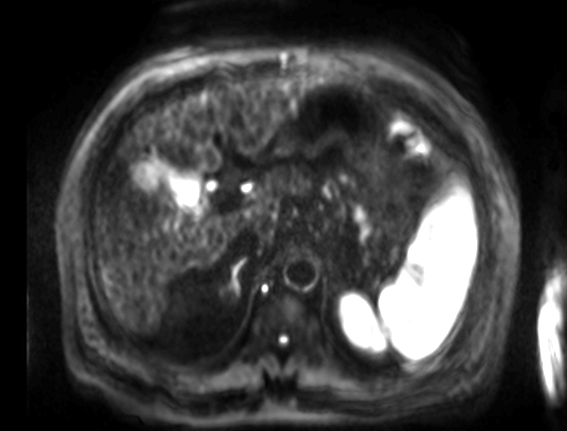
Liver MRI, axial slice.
DWI at high b-value (b = 600 s/mm²).
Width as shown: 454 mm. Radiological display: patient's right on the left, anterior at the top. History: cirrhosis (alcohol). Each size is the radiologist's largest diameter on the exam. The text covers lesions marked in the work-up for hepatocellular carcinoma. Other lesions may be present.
Description: There is a lesion of 48 mm in segment 5. It is much brighter than the liver on high b-value diffusion. This slice passes off its center.
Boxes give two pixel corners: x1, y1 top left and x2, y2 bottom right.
The lesion lies within x1=130 y1=156 x2=165 y2=191.
Summary: On the whole exam it was read as LR-5, definitely HCC. Biopsy: well differentiated hepatocellular carcinoma.